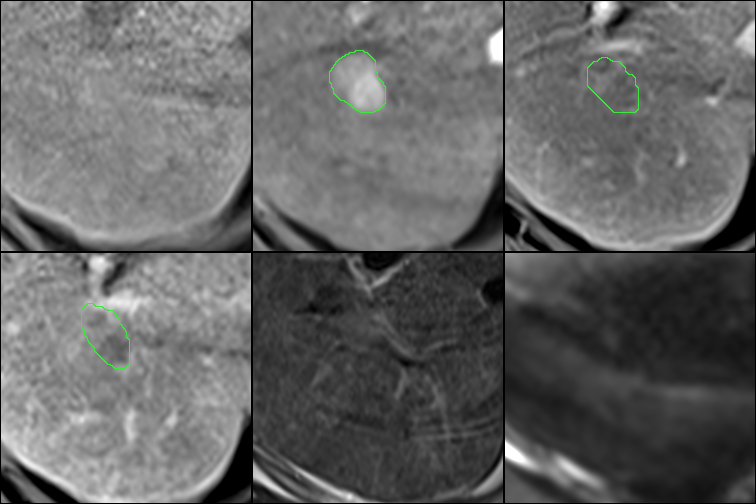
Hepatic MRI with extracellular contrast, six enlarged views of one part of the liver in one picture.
Tiles from left to right. Upper row: pre-contrast T1; arterial phase; portal venous phase. Lower row: delayed phase; T2 with incomplete fat suppression; high-b DWI.
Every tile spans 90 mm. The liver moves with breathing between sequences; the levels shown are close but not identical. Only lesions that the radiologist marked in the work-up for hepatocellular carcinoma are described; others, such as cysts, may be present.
Findings: There is a 2.9 cm segment VII lesion. It enhances more than the liver in the arterial phase. It shows subtle washout in the portal venous phase. It is darker than the liver in the delayed phase (washout) and has an enhancing capsule. It cannot be told from the liver on pre-contrast T1 or on high b-value diffusion.
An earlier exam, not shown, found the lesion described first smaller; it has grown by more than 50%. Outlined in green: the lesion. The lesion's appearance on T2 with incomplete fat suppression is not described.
IMPRESSION: Lesion of 2.9 cm in segment VII. Major LI-RADS features recorded: arterial phase hyperenhancement, washout, an enhancing capsule and threshold growth. LI-RADS category LR-5 (definitely HCC). HCC by imaging criteria.